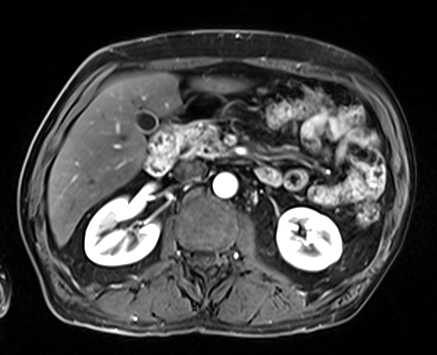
MRI abdomen, liver protocol, transverse image.
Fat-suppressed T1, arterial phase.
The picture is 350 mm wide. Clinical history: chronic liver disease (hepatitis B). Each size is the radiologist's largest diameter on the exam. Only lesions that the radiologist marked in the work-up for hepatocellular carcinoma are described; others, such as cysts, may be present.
Summary: No HCC was found on this exam.
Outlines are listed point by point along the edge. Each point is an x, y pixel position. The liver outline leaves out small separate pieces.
The outline of the liver runs through (154, 75) (167, 75) (177, 80) (176, 93) (179, 104) (161, 117) (147, 106) (138, 108) (132, 114) (132, 123) (144, 142) (145, 149) (143, 158) (137, 168) (127, 179) (120, 185) (102, 194) (96, 202) (81, 213) (73, 226) (68, 239) (60, 245) (56, 240) (51, 227) (49, 181) (54, 163) (72, 132) (72, 129) (78, 119) (94, 104) (98, 96) (110, 86) (128, 79). Another part of it: (203, 80) (236, 81) (248, 86) (244, 88) (215, 90) (198, 87) (195, 84).